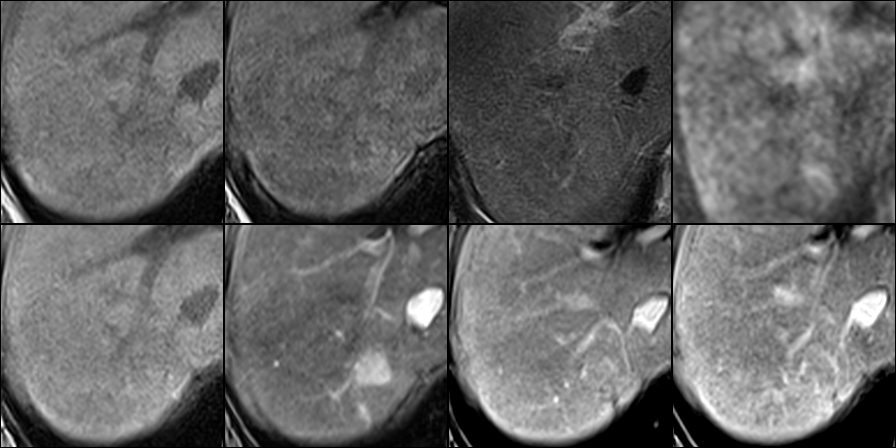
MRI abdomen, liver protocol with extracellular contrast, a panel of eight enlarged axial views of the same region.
Top row, left to right: in-phase T1; opposed-phase T1; fat-suppressed T2; high-b DWI. Bottom row: pre-contrast T1; arterial phase; portal venous phase; delayed phase.
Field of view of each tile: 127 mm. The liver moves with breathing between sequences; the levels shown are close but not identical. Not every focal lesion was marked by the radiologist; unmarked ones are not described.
{"findings": "This image shows a lesion of 28 mm in segment 7. It is slightly brighter than the liver on T2. It enhances more than the liver in the arterial phase. It is about isointense to the liver in the portal venous phase and has no enhancing capsule. It is partly darker than the liver in the delayed phase (subtle washout). It has no correlate on high b-value diffusion or on pre-contrast T1.",
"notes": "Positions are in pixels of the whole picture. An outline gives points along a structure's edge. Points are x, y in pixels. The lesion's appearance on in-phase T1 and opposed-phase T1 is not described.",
"position": "Outline of the lesion on the delayed phase tile: 812,345 820,345 834,361 836,368 836,383 824,390 817,390 813,381 803,378 803,359 805,352.", "impression": "28 mm segment 7 lesion. LI-RADS LR-5. Biopsy: well differentiated hepatocellular carcinoma."}